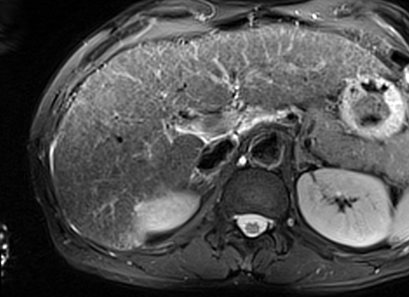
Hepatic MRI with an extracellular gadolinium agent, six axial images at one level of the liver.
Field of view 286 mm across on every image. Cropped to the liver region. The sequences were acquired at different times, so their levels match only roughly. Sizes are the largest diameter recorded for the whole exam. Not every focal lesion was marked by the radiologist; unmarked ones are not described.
Image 1: Fat-suppressed T2. A 22 mm observation in segment V is mildly hyperintense on T2.
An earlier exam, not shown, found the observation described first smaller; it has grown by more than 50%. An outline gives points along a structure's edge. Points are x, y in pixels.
The outline of the observation runs through 102,89 113,91 113,96 115,98 113,105 99,103 99,92.
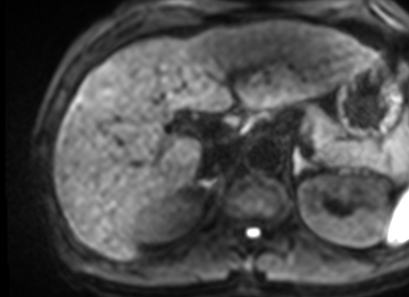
Image 2: Diffusion-weighted, high b-value (b = 800). The observation is mildly hyperintense on high b-value diffusion. Outline of the observation: 103,90 111,90 114,93 114,100 109,105 105,105 101,99 101,92.
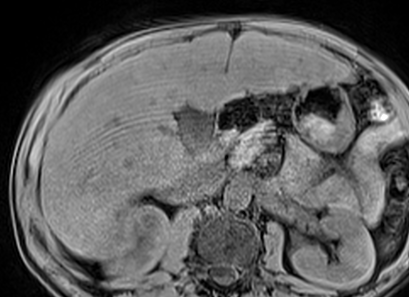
Image 3: Unenhanced T1 fat-sat. The observation cannot be told from the liver on pre-contrast T1.
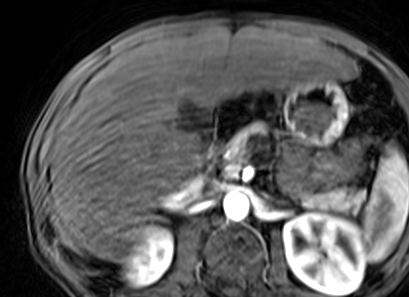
Image 4: Fat-suppressed T1, arterial phase. The observation shows arterial phase hyperenhancement. The outline of the observation runs through 104,86 108,87 110,94 113,96 113,100 100,101 97,99 97,94.
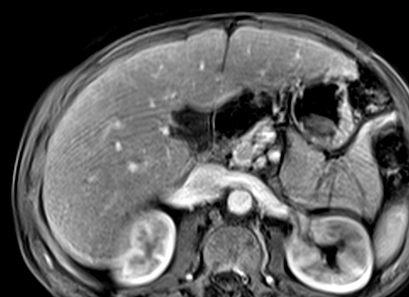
Image 5: Portal venous phase T1 with fat suppression. The observation has nearly the same signal as the liver in the portal venous phase and is bordered by an enhancing capsule. Outline of the observation: 98,99 107,99 110,102 110,106 105,109 103,115 98,115 93,108 93,102.
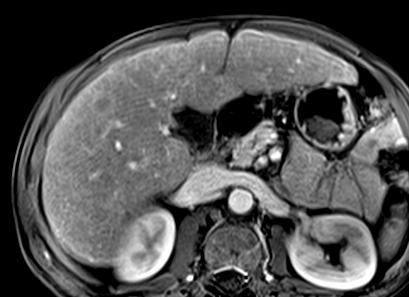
Image 6: T1 fat-sat after contrast, delayed phase. The observation shows subtle washout in the delayed phase and is bordered by an enhancing capsule. The outline of the observation runs through 102,93 109,93 114,98 114,107 109,117 97,117 90,108 92,99.
These views pass off its widest part. LR-5 (definitely HCC). Biopsy: poorly differentiated hepatocellular carcinoma.